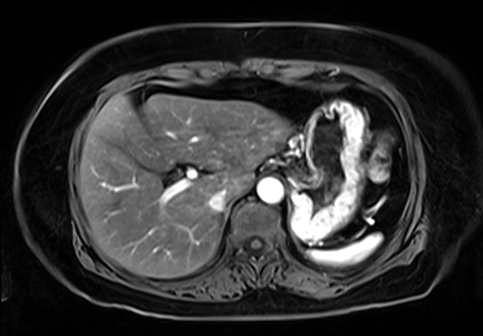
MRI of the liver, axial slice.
Fat-suppressed T1, arterial phase.
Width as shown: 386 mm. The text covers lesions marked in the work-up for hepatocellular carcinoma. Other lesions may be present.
No hepatocellular carcinoma was diagnosed in this patient. Chronic liver disease without cirrhosis.
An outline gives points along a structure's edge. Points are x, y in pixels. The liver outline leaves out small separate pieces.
Liver outline: 123,95 128,98 131,108 136,112 142,111 151,97 164,95 207,102 248,103 273,113 287,124 288,132 274,149 252,166 252,181 246,191 228,200 227,187 222,186 210,194 207,206 218,212 216,239 206,259 187,273 170,276 143,273 117,261 101,243 86,211 82,187 82,159 87,140 93,133 104,143 120,150 137,167 159,179 162,187 158,197 160,204 167,204 173,197 202,179 219,173 218,170 194,161 180,160 168,170 158,170 141,162 125,148 100,136 94,128 99,116 114,99.